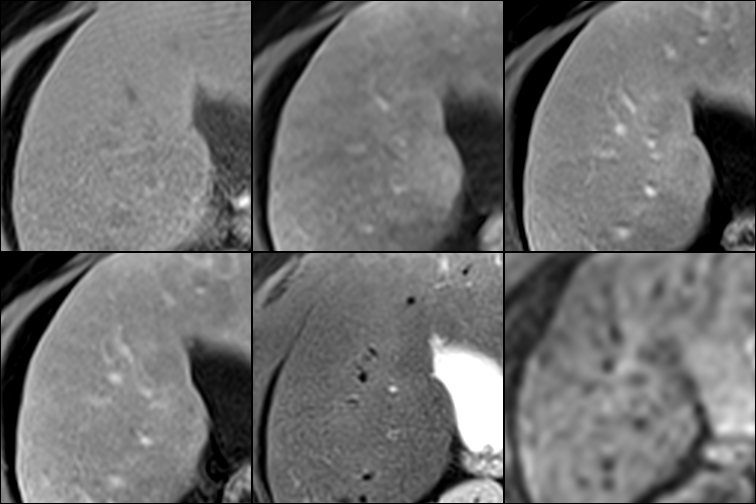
Liver MRI with gadolinium, six enlarged views of one part of the liver in one picture.
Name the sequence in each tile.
Tiles from left to right. Upper row: pre-contrast T1; arterial phase; portal venous phase. Lower row: delayed phase; fat-suppressed T2; high-b DWI.
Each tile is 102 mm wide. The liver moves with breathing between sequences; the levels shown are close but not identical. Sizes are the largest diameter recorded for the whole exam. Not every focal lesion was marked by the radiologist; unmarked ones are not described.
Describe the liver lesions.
No hepatocellular carcinoma was diagnosed in this patient. Background: cirrhosis.